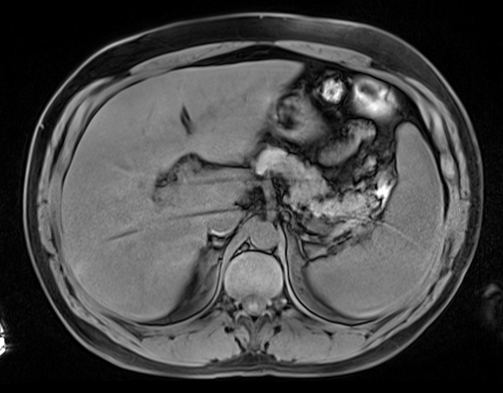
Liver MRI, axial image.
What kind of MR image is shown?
Unenhanced T1 fat-sat.
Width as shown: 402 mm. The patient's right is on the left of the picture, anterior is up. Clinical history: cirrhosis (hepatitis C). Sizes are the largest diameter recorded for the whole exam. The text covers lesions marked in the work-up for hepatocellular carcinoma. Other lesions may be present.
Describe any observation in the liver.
19 mm segment 7 lesion. It has nearly the same signal as the liver on pre-contrast T1. Lesion of 70 mm in segment 1. It is about isointense to the liver on pre-contrast T1.
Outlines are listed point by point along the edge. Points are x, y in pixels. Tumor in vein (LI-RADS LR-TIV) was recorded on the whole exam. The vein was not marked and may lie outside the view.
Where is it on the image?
Outline of the lesion in segment 7: 82,263 86,264 84,286 78,280 80,266. Outline of the lesion in segment 1: 208,171 228,172 233,180 242,186 240,193 226,203 210,203 194,206 178,206 174,204 172,201 173,195 181,185 198,174.